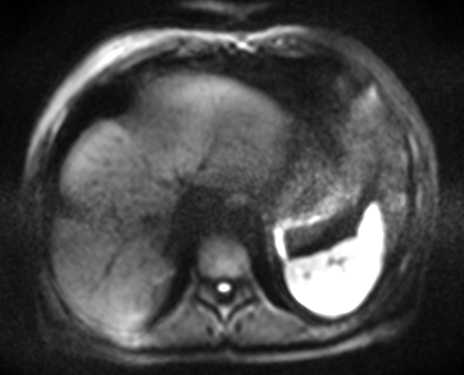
MRI of the liver, axial image.
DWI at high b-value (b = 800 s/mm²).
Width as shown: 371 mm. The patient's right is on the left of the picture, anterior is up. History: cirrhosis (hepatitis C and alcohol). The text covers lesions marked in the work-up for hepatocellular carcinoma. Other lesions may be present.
No HCC was found on this exam.